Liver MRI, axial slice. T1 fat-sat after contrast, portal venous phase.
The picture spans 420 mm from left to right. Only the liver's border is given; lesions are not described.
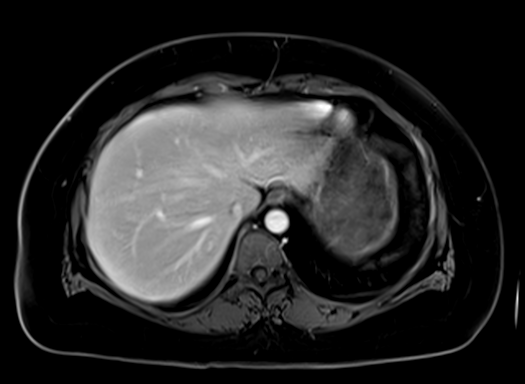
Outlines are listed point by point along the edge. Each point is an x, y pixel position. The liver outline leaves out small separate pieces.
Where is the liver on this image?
Liver outline: 185,102 267,103 269,105 273,105 279,110 283,110 298,117 307,128 314,143 314,148 316,150 316,179 314,181 314,186 307,189 290,189 281,186 279,183 274,181 263,186 260,191 260,204 235,232 229,248 209,284 199,293 193,294 187,298 166,299 164,301 146,303 128,293 113,278 90,246 90,176 92,174 92,166 100,150 123,128 151,110.